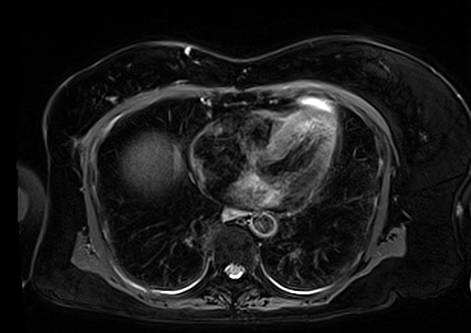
Liver MRI, axial image.
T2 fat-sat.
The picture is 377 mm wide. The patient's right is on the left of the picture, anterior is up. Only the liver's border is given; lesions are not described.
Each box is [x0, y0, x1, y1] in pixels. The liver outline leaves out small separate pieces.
Bounding box of the liver: [126, 134, 172, 193].